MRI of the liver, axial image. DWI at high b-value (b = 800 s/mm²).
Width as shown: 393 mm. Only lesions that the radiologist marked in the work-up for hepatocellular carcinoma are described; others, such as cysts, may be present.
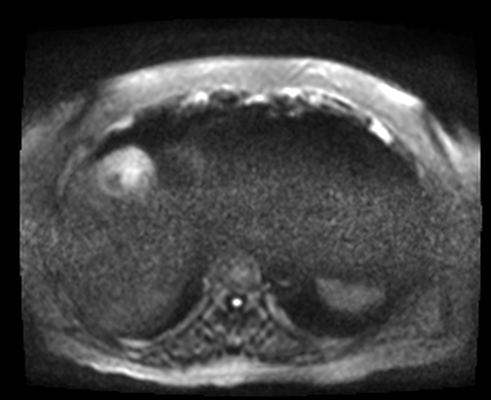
Reading: A 57 mm segment VIII observation is seen. It is brighter than the liver on high b-value diffusion.
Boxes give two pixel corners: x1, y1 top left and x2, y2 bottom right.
The observation lies within x1=99 y1=146 x2=155 y2=199.
Conclusion: On the whole exam it was read as LI-RADS category LR-5 (definitely HCC). HCC by imaging criteria.